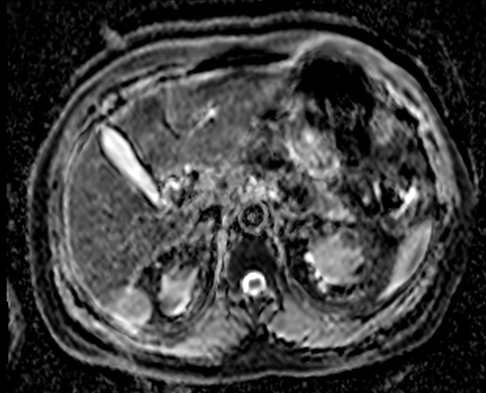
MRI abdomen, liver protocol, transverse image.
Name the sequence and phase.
Apparent diffusion coefficient map.
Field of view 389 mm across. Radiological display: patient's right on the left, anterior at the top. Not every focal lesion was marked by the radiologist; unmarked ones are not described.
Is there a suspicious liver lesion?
A 50 mm lesion in segments 6 and 7 is seen. It is bright on the ADC map. This slice passes off its center.
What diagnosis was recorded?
With all sequences, the radiologist's category is LR-5 (definitely HCC). HCC by imaging criteria.